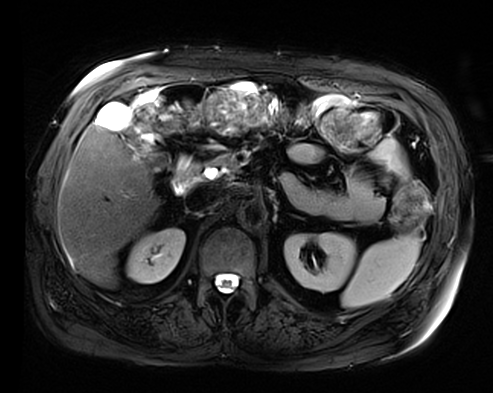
MRI abdomen, liver protocol, axial image.
T2 with fat suppression.
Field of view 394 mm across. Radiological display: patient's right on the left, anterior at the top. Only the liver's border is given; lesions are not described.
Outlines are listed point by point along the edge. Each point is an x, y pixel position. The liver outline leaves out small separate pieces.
The outline of the liver runs through 90,129 93,129 100,135 116,135 123,141 128,152 135,159 146,162 151,172 151,192 160,204 160,208 155,216 136,232 116,254 117,276 119,278 120,289 99,288 76,270 65,246 60,227 60,199 65,187 65,182 74,160 83,145 83,140.